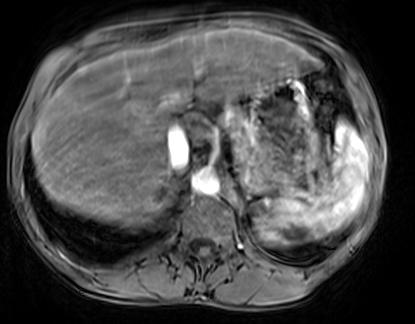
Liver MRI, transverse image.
Fat-suppressed T1, arterial phase.
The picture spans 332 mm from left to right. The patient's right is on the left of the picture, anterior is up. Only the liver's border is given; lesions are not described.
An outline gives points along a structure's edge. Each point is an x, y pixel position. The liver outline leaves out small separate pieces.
Liver outline: 230,34 255,36 281,43 305,55 307,58 306,64 284,68 274,74 263,76 257,75 238,81 220,94 211,97 201,97 198,95 189,101 187,108 181,108 173,111 170,114 169,122 163,135 166,160 164,178 156,189 130,211 120,214 98,215 64,204 55,194 44,176 38,156 37,134 45,117 71,85 103,62 127,55 166,52 190,42.